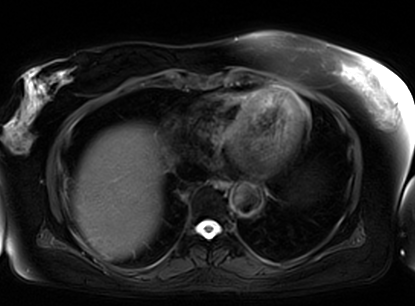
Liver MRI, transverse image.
T2 with fat suppression.
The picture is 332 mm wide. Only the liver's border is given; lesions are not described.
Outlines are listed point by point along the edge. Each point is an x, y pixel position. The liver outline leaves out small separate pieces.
The liver's border passes through (131, 124) (144, 124) (151, 129) (160, 162) (160, 207) (154, 230) (146, 244) (138, 253) (125, 259) (119, 259) (102, 253) (83, 231) (74, 208) (74, 183) (76, 181) (77, 170) (82, 159) (97, 140) (112, 129) (129, 126).